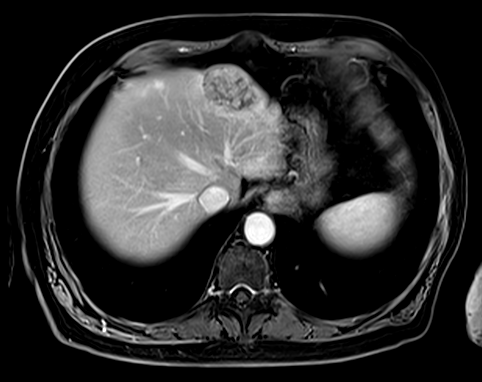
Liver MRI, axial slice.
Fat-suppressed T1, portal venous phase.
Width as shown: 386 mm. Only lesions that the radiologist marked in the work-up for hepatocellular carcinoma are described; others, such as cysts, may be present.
Reading: This image shows an observation of 62 mm in segments 2 and 3. It shows washout in the portal venous phase. This slice passes off its center. An enhancing capsule in the portal venous phase was recorded for this lesion.
IMPRESSION: Reading of the full exam: LI-RADS category LR-5 (definitely HCC). HCC by imaging criteria.